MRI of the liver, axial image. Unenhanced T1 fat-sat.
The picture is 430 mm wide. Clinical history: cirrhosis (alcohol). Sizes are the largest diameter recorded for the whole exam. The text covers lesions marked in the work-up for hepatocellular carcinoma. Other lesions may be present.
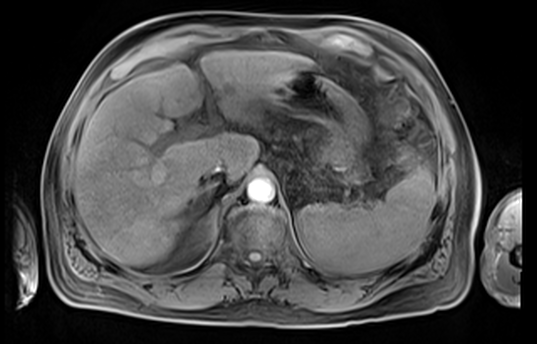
Findings: This image shows a 34 mm segment 5 lesion. It is slightly brighter than the liver on pre-contrast T1.
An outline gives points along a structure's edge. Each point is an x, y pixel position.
Outline of the lesion: 141,156 151,156 160,161 165,166 165,175 159,184 153,187 141,187 134,180 134,167 136,165 136,161.
IMPRESSION: On the whole exam it was read as LI-RADS LR-5. Tissue diagnosis: well differentiated HCC.